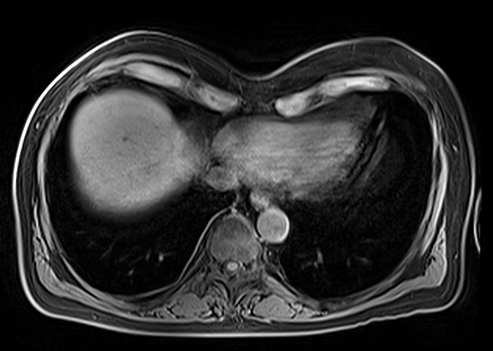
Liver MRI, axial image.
Fat-suppressed T1 before contrast.
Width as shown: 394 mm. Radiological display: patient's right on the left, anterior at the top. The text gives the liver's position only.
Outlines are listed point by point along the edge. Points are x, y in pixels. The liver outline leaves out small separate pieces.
The outline of the liver runs through 108,93 139,94 157,102 190,148 195,149 204,160 207,168 206,176 193,181 190,184 186,184 143,206 112,206 104,201 94,198 77,176 77,171 72,160 72,134 75,128 75,117 91,102.